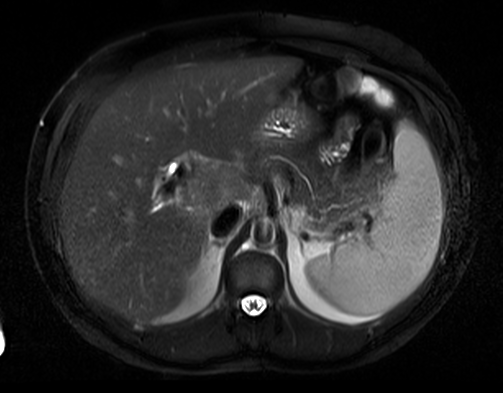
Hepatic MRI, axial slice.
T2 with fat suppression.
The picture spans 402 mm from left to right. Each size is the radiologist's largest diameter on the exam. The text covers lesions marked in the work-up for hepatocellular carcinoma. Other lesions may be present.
70 mm segment 1 observation. It is slightly brighter than the liver on T2.
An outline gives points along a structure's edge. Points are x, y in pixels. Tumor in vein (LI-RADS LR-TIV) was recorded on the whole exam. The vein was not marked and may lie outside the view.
The outline of the observation runs through 200,162 225,163 235,167 253,187 251,197 226,202 208,222 182,215 178,211 178,203 175,200 177,185 193,170 194,165.